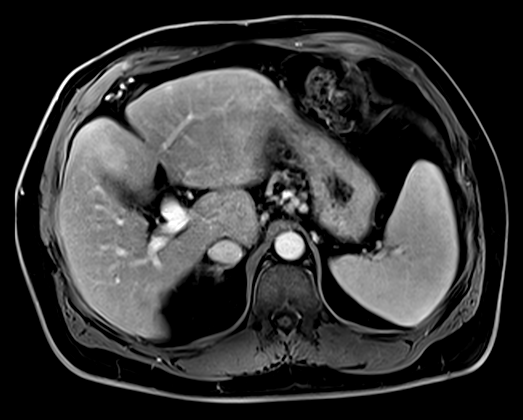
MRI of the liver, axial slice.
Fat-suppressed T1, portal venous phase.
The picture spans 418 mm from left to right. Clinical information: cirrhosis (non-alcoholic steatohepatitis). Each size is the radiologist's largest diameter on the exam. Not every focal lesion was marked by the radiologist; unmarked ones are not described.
Findings: There is a 32 mm observation in segment IV. It remains hyperintense to the liver in the portal venous phase without washout.
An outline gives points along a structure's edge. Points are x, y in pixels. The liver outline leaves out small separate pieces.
Outline of the observation: 107,144 111,144 113,146 121,146 124,149 126,167 123,170 112,171 106,164 101,151 103,146.
Summary: On the whole exam it was read as LI-RADS category LR-5 (definitely HCC). HCC by imaging criteria.
The liver's border passes through 222,75 252,77 264,82 269,91 267,113 273,124 272,140 259,159 259,177 238,188 248,204 254,236 251,241 244,241 229,231 216,232 178,275 156,289 153,307 155,324 147,329 126,326 108,315 89,296 74,263 66,233 65,199 77,148 95,125 108,124 148,149 152,157 152,174 145,182 127,185 111,177 103,177 102,183 113,197 137,215 144,224 145,249 150,256 185,229 189,209 199,199 211,196 213,188 175,182 169,175 164,159 157,154 151,143 151,137 135,124 132,109 166,88.